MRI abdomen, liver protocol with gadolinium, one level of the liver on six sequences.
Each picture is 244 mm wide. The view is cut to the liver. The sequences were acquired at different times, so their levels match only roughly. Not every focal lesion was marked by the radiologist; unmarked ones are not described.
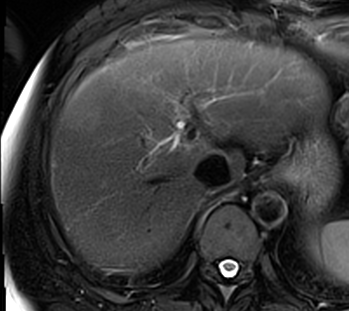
(1/6) Fat-suppressed T2. The nodule of 9 mm in segment 8 has no correlate on T2.
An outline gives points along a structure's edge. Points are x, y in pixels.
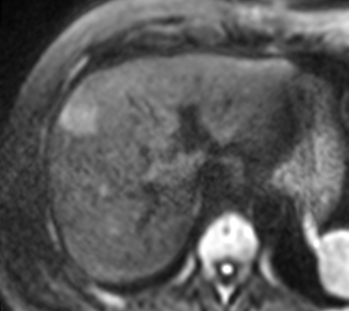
(2/6) DWI at high b-value (b = 800). The 9 mm nodule in segment 8 is brighter than the liver on high b-value diffusion. Outline of the 9 mm nodule in segment 8: 103,183 106,185 106,194 101,192 101,185.
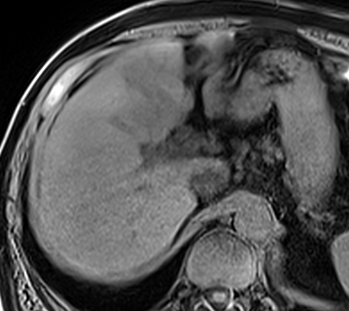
(3/6) Unenhanced T1 fat-sat. The 9 mm nodule in segment 8 is not visible on pre-contrast T1.
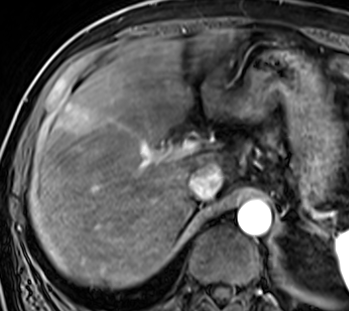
(4/6) Arterial phase T1 with fat suppression. The 9 mm nodule in segment 8 shows arterial phase hyperenhancement.
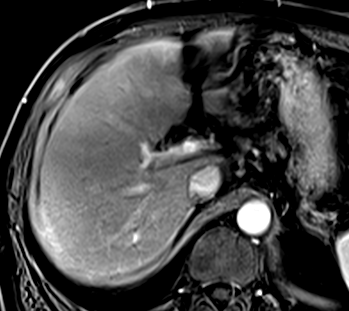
(5/6) Fat-suppressed T1, portal venous phase. The 9 mm nodule in segment 8 is about isointense to the liver in the portal venous phase and has no enhancing capsule. Outline of the 9 mm nodule in segment 8: 94,184 100,188 99,194 90,193 90,188.
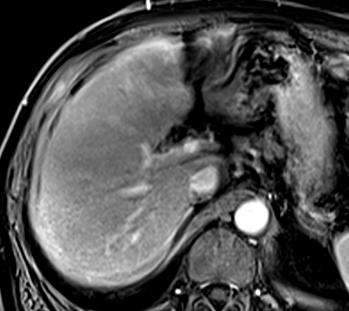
(6/6) Fat-suppressed T1, delayed phase. The 9 mm nodule in segment 8 has no correlate in the delayed phase.
The radiologist also recorded washout in the portal venous phase, which is at most subtle on these images. Major LI-RADS features recorded: arterial phase hyperenhancement and washout. LI-RADS category LR-4 (probably HCC). The radiologist's working diagnosis was a dysplastic nodule. A further 3.5 cm mass in segment 8 is also in view (LR-5, biopsy-proven HCC).